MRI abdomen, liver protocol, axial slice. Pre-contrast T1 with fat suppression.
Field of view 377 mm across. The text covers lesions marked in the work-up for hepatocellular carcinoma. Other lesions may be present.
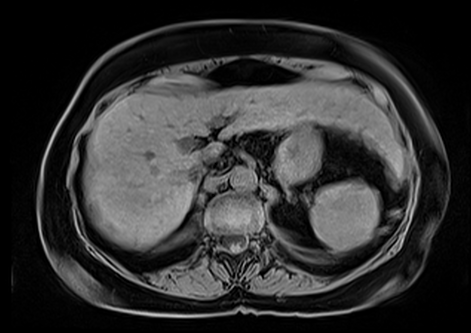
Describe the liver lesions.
A lesion of 1.6 cm in segment 8 is seen. It is darker than the liver on pre-contrast T1. This slice passes off its center.
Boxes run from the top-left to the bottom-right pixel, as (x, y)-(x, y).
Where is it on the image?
The lesion lies within (151, 164)-(160, 175).
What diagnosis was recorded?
Recorded as hepatocellular carcinoma.